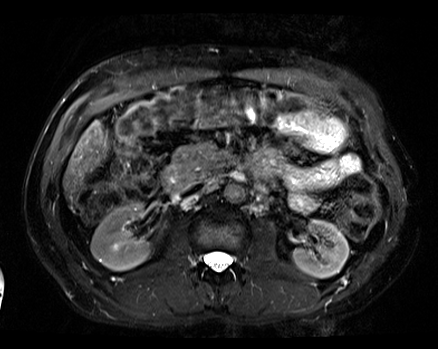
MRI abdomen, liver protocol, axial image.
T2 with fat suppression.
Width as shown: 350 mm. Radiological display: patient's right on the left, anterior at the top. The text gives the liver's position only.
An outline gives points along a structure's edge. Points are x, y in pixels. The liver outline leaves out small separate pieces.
The liver's border passes through 96,121 99,123 107,139 104,153 100,161 85,172 79,186 76,188 67,187 64,181 79,141.